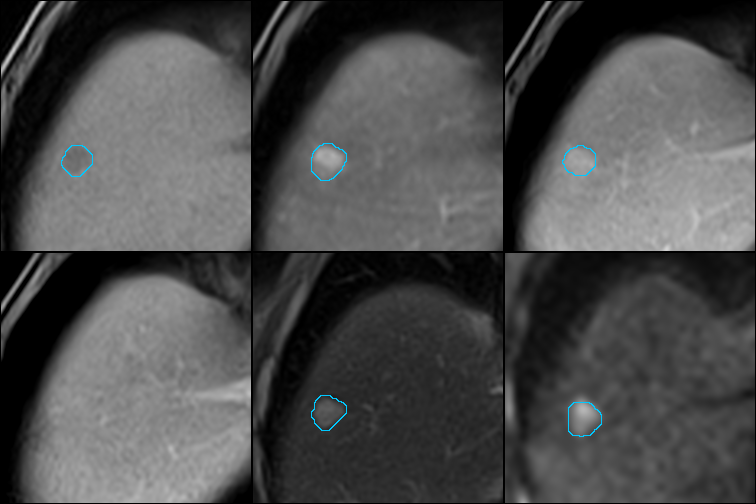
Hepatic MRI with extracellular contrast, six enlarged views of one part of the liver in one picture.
Top row, left to right: pre-contrast T1; arterial phase; portal venous phase. Bottom row: delayed phase; fat-suppressed T2; high-b DWI.
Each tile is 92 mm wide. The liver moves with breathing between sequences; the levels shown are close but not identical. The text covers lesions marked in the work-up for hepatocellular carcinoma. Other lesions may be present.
There is a nodule of 12 mm in segment 7. It is darker than the liver on pre-contrast T1. It shows arterial phase hyperenhancement. It remains hyperintense to the liver in the portal venous phase without washout and shows no capsule. It has high signal on T2. It is brighter than the liver on high b-value diffusion. It has no correlate in the delayed phase.
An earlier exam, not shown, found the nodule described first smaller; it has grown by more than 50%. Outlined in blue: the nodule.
LR-4 (probably HCC). The major features alone would give LR-5; the radiologist chose one step lower. Recorded as a presumed dysplastic nodule; not diagnosed as HCC.